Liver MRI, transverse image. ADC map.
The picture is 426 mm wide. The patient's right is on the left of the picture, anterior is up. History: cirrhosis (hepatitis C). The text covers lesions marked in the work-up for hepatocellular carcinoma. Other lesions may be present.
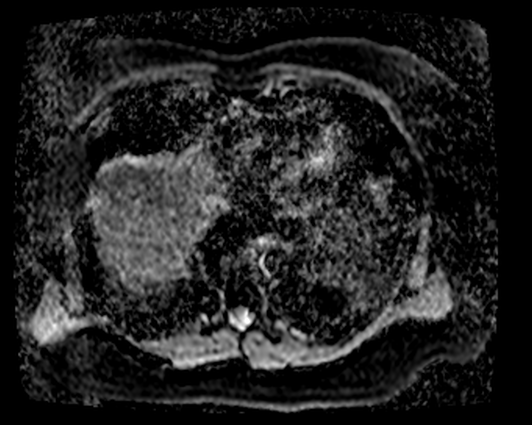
Conclusion: No HCC was found on this exam.